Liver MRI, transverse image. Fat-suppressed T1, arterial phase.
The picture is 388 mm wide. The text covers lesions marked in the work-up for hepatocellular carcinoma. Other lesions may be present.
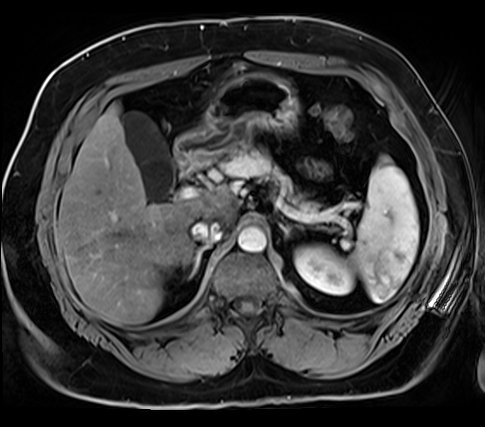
- Impression: No HCC was found on this exam. The liver is cirrhotic.